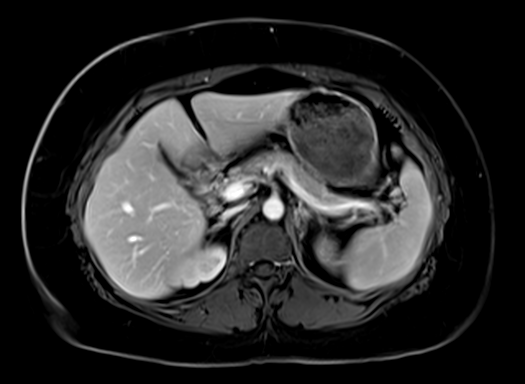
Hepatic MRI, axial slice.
Fat-suppressed T1, portal venous phase.
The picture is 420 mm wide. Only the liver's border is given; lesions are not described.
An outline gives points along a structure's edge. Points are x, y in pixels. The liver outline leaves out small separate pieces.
Liver outline: 302,87 307,87 307,89 293,102 286,115 267,133 245,148 234,161 228,163 221,157 207,153 193,153 186,158 187,170 183,171 178,178 197,195 206,211 206,236 200,242 185,248 179,254 176,263 176,294 171,299 168,301 150,301 127,293 102,265 97,248 85,228 85,198 97,167 120,146 126,135 156,105 169,97 178,97 184,100 194,130 198,137 206,142 207,140 190,110 190,101 195,94 271,94.